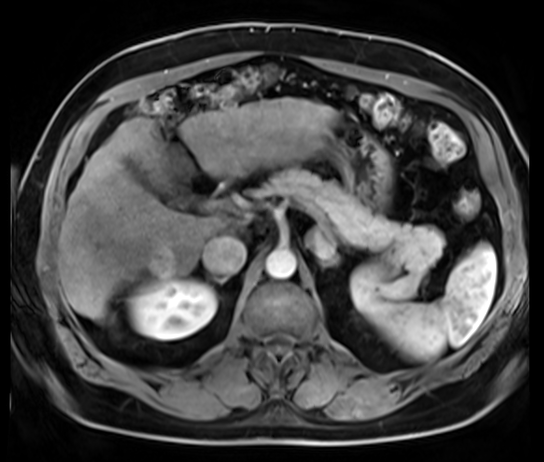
Liver MRI, transverse image.
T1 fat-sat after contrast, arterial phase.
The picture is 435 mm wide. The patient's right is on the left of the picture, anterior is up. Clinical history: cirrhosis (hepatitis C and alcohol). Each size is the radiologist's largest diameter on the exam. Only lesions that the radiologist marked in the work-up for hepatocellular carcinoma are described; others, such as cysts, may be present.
There is a 3.2 cm lesion in segment 6. It shows arterial phase hyperenhancement.
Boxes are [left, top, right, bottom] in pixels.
Position of the lesion: [151, 247, 175, 277].